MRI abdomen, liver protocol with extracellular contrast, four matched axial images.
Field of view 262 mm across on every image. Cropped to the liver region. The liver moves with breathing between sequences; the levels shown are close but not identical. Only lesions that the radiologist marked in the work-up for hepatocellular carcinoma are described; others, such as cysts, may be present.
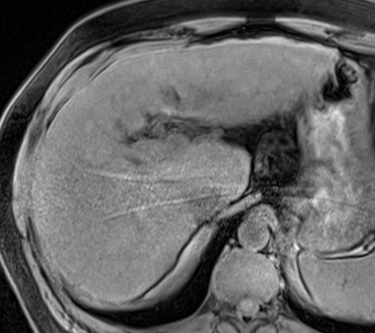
(1/4) Fat-suppressed T1 before contrast. An observation in segment 8 has nearly the same signal as the liver on pre-contrast T1.
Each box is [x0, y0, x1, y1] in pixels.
The observation in segment 8 lies within [77, 150, 104, 179].
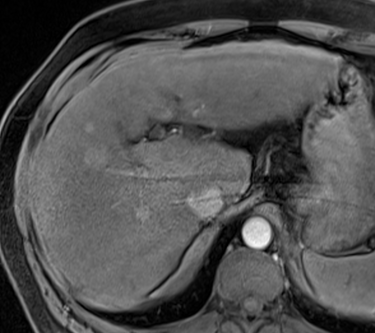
(2/4) Arterial phase T1 with fat suppression. The observation in segment 8 shows arterial phase hyperenhancement. Position of the observation in segment 8: [83, 146, 110, 175].
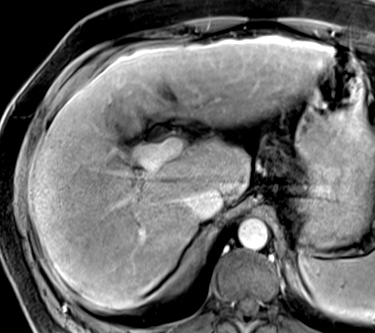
(3/4) Portal venous phase T1 with fat suppression. The observation in segment 8 has nearly the same signal as the liver in the portal venous phase. Position of the observation in segment 8: [80, 147, 107, 176].
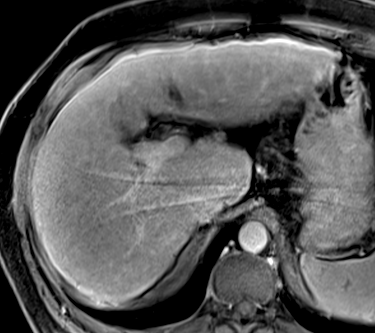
(4/4) Delayed phase T1 with fat suppression. The observation in segment 8 is partly darker than the liver in the delayed phase (subtle washout). Bounding box of the observation in segment 8: [79, 150, 105, 179].
- Findings: The radiologist also recorded an enhancing capsule.
- Impression: Segment 8 observation. Major features: arterial phase hyperenhancement, washout and an enhancing capsule. LI-RADS category LR-5 (definitely HCC). Diagnosed as hepatocellular carcinoma on imaging. Another marked finding is an 11 mm observation in segment 6 (LR-3, presumed dysplastic nodule). Another marked finding is a segment 5 observation (LR-3, presumed dysplastic nodule).